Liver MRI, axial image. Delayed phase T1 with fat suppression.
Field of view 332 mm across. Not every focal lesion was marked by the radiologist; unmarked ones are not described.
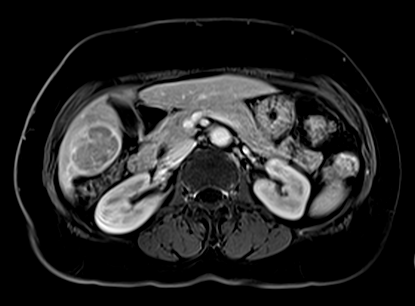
There is a 47 mm observation in segment 5. It is darker than the liver in the delayed phase (washout) and has an enhancing capsule.